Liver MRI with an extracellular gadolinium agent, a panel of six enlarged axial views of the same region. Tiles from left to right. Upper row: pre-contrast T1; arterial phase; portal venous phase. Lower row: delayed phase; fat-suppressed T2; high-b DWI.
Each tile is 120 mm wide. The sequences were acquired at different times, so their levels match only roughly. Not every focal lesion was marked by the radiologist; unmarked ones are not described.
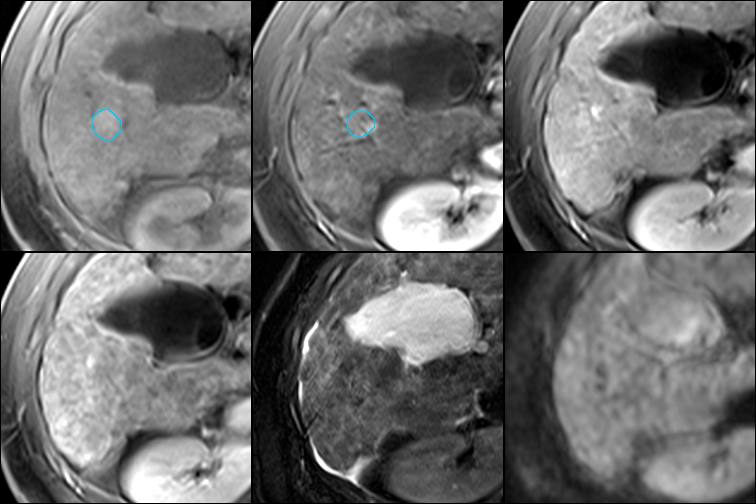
- Findings: A 16 mm segment V observation is seen. It is hyperintense on pre-contrast T1. It is hyperintense in the arterial phase. It has no correlate in the portal venous phase, in the delayed phase, on T2 or on high b-value diffusion.
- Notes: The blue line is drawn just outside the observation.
- Impression: Observation of 16 mm in segment V. Major LI-RADS features recorded: arterial phase hyperenhancement. LR-3, intermediate probability of malignancy. Recorded as a presumed dysplastic nodule; not diagnosed as HCC.